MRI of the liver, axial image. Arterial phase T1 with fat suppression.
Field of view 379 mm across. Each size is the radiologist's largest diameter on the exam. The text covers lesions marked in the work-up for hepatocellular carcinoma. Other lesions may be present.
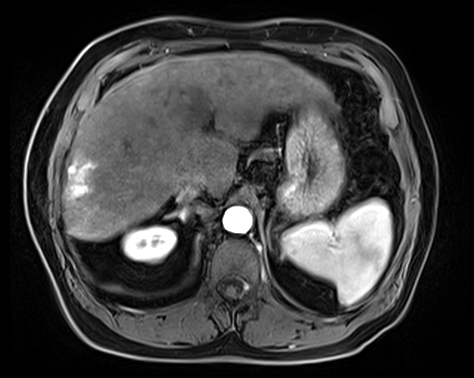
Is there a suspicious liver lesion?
There is a mass of 63 mm in segments 5, 6, 7 and 8. It shows arterial phase hyperenhancement. This slice passes off its center.
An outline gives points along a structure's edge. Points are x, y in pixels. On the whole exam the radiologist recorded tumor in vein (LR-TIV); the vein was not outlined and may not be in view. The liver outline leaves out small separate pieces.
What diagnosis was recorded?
Tissue diagnosis: HCC.
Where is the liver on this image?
The liver's border passes through (213, 61) (264, 61) (283, 65) (301, 74) (334, 105) (322, 103) (314, 98) (292, 98) (280, 104) (274, 101) (261, 101) (255, 115) (257, 129) (251, 135) (231, 134) (224, 131) (219, 126) (218, 109) (215, 107) (200, 130) (209, 138) (215, 139) (233, 150) (229, 174) (221, 190) (215, 192) (198, 178) (194, 182) (193, 193) (189, 197) (179, 197) (179, 190) (172, 189) (150, 212) (121, 223) (108, 235) (89, 238) (71, 230) (63, 207) (71, 154) (95, 111) (120, 90) (151, 72) (165, 71) (179, 65).